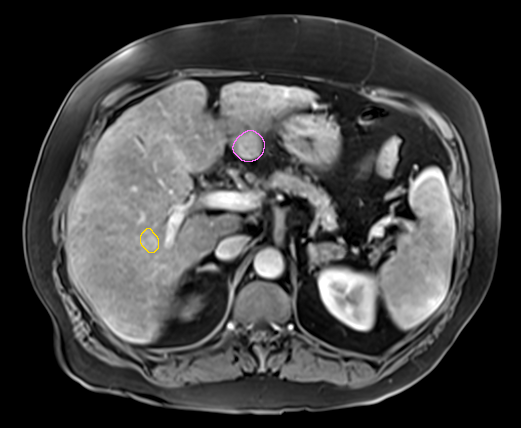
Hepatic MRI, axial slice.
Fat-suppressed T1, portal venous phase.
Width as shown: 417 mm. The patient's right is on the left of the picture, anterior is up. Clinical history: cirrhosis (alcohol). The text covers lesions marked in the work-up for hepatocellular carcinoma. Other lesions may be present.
Reading: There is a 17 mm lesion in segment 6. It is about isointense to the liver in the portal venous phase. The radiologist also recorded an enhancing capsule in the portal venous phase. Washout in the portal venous phase was recorded for this lesion and is subtle at most on this image. There is a lesion of 25 mm in segment 3. It is brighter than the liver in the portal venous phase. An enhancing capsule in the portal venous phase was recorded for this lesion. Washout in the portal venous phase was recorded for this lesion but is not obvious on this image.
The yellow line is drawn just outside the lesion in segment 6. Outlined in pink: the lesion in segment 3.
IMPRESSION: Whole exam. The lesion in segment 6: LR-5, HCC by imaging. The lesion in segment 3: LR-5, HCC by imaging.